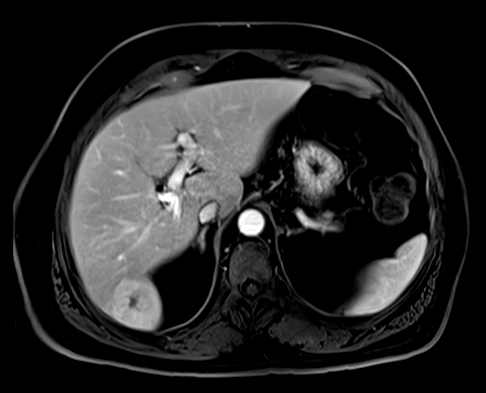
Hepatic MRI, axial image.
Fat-suppressed T1, portal venous phase.
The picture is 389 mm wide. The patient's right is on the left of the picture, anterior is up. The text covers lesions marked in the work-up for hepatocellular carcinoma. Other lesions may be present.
Reading: A 50 mm observation in segments 6 and 7 is seen. It stays brighter than the liver in the portal venous phase (no washout). An enhancing capsule in the portal venous phase was recorded for this lesion.
Summary: With all sequences, the radiologist's category is LI-RADS LR-5. Diagnosed as hepatocellular carcinoma on imaging.